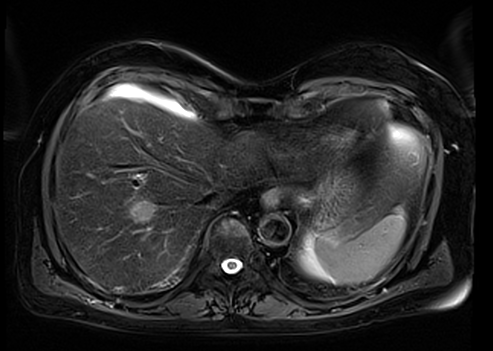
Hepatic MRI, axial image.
T2 with fat suppression.
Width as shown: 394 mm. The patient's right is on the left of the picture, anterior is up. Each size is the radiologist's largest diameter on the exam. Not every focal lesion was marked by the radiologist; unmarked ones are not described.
{"findings": "30 mm segment 7 lesion. It has high signal on T2.",
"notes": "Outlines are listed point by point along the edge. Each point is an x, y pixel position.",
"position": "Outline of the lesion: (134, 200) (149, 200) (156, 204) (157, 208) (155, 215) (147, 223) (135, 223) (128, 216) (128, 206).", "impression": "Reading of the full exam: LI-RADS category LR-5 (definitely HCC). Tissue diagnosis: poorly differentiated HCC."}